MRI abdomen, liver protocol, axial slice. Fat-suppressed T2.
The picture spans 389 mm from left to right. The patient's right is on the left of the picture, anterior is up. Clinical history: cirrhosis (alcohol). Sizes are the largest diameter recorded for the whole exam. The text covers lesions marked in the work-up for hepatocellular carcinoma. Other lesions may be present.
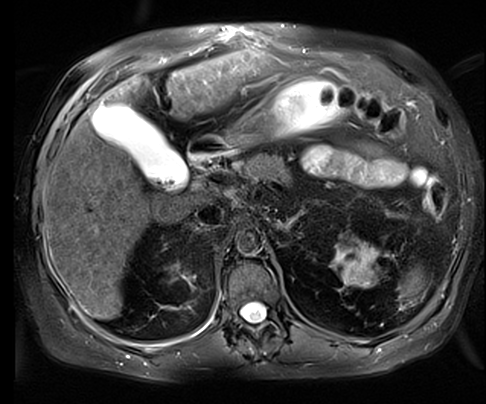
Conclusion: No hepatocellular carcinoma was diagnosed in this patient.